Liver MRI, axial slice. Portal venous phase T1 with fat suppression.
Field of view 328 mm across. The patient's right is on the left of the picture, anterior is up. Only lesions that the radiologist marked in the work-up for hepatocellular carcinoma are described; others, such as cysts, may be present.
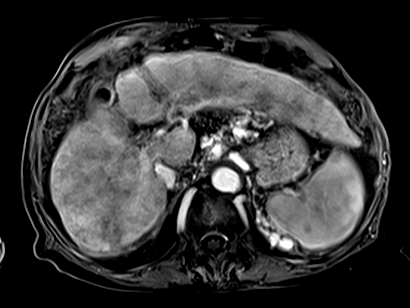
Description: This image shows a 1.3 cm lesion in segment VII. It remains hyperintense to the liver in the portal venous phase without washout and has no enhancing capsule.
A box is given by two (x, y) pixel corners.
Position of the lesion: (77, 215)-(90, 226).
Conclusion: On the whole exam it was read as LI-RADS category LR-5 (definitely HCC). Biopsy showed moderately differentiated hepatocellular carcinoma.